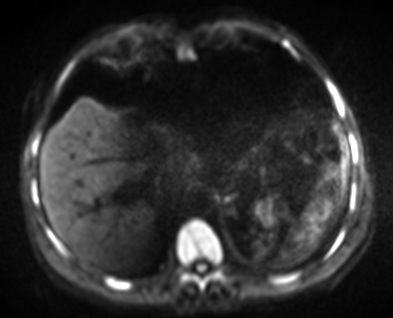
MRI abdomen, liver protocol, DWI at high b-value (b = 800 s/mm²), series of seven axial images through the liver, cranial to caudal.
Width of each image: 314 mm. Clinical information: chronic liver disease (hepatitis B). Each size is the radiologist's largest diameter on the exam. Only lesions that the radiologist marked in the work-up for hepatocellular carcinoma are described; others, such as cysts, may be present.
(1/7)
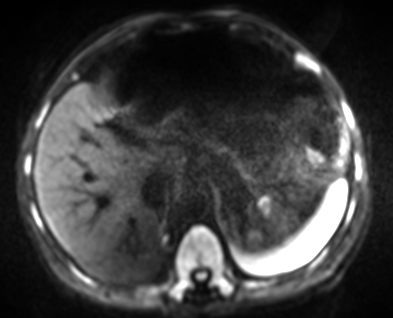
(2/7)
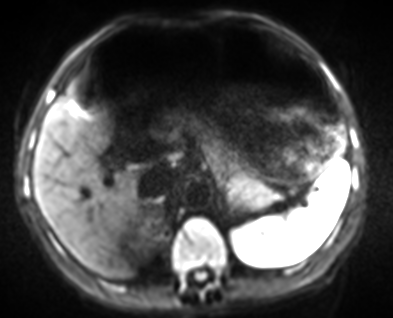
(3/7)
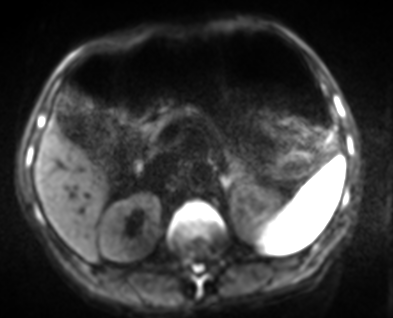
(4/7)
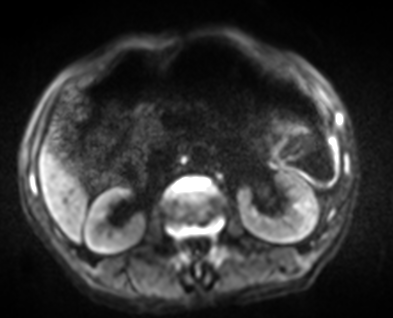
(5/7)
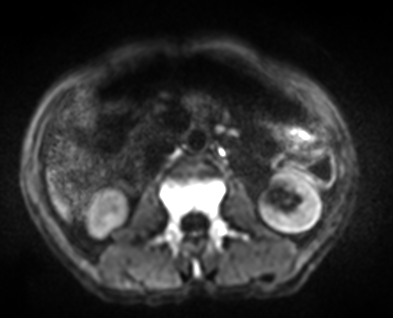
(6/7)
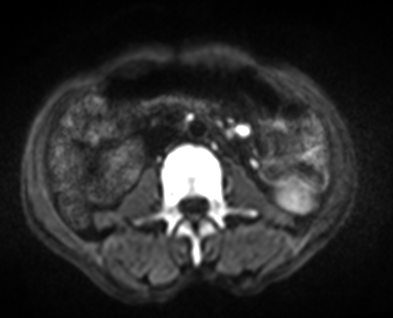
(7/7)
Summary: No HCC was found on this exam.